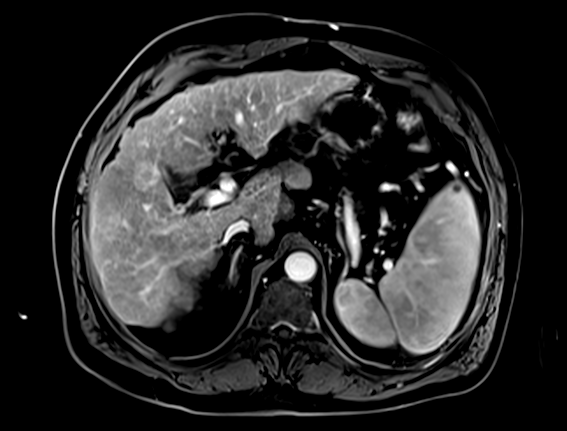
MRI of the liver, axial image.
Fat-suppressed T1, portal venous phase.
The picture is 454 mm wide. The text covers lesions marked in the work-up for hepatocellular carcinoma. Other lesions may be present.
There is a 4.8 cm mass in segment V. It is brighter than the liver in the portal venous phase. It is cut away from its widest part here. An enhancing capsule in the portal venous phase was recorded for this lesion. Washout in the portal venous phase was recorded for this lesion but is not obvious on this image.
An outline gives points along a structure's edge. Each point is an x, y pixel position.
The outline of the mass runs through 141,161 151,163 160,173 160,178 157,182 146,190 139,190 133,182 133,167.